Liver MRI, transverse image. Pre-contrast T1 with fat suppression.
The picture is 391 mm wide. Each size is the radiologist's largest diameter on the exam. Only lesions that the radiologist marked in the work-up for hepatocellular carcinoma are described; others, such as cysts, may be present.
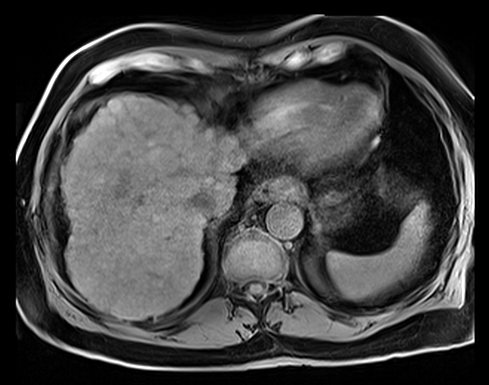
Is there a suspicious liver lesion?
There is a 3.1 cm segment 4 lesion. It is mildly hyperintense on pre-contrast T1.
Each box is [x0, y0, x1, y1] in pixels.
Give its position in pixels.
The lesion lies within [147, 145, 178, 174].